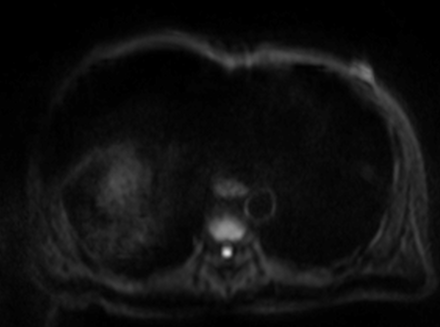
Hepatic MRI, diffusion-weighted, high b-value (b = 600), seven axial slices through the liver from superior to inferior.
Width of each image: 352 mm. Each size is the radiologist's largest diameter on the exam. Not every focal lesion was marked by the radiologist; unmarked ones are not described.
(1/7)
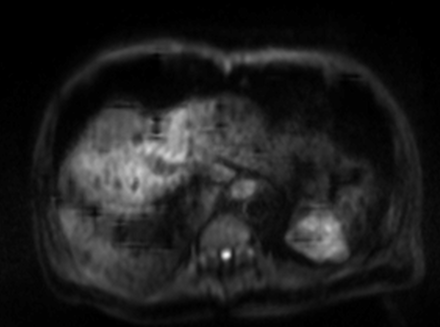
(2/7)
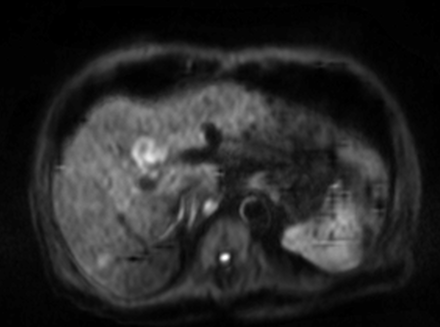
(3/7) A 15 mm segment VII observation has high signal on high b-value diffusion. A 17 mm segment I observation has high signal on high b-value diffusion.
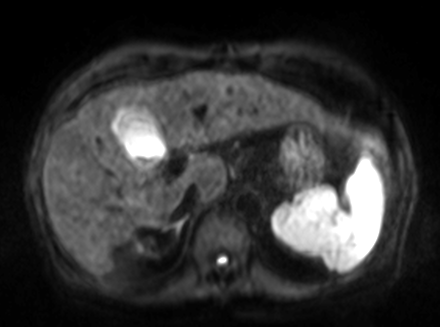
(4/7)
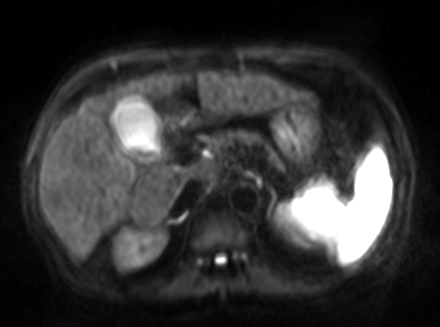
(5/7)
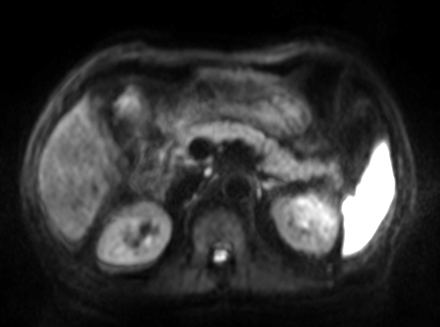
(6/7)
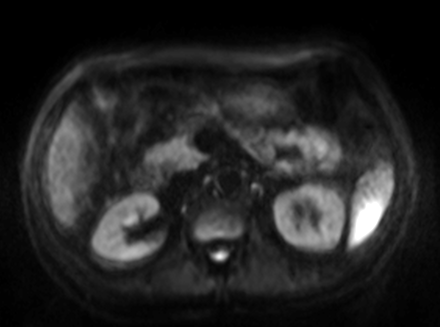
(7/7)
Impression: Two lesions marked on this exam: observation of 15 mm in segment VII, LR-5, HCC by imaging; observation of 17 mm in segment I, LR-5, HCC by imaging. Recorded pattern: multiple tumors; Barcelona criteria: early stage. Known cirrhosis. The radiologist recorded moderate cirrhotic distortion, a nodular contour and varices as a sign of portal hypertension.